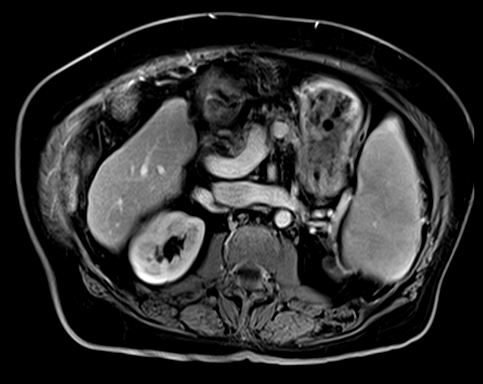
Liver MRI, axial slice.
Fat-suppressed T1, portal venous phase.
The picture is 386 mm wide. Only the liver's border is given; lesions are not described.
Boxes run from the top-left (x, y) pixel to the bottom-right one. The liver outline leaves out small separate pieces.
The liver lies within (89, 99) to (193, 245).